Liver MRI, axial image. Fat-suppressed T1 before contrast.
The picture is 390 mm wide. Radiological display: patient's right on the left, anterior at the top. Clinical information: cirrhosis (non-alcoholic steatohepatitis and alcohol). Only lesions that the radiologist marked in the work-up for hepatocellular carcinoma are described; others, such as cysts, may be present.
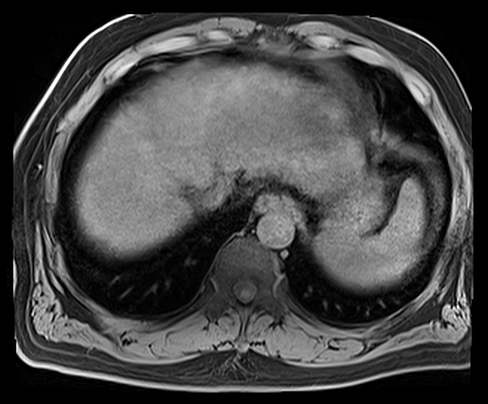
{"findings": "A 15 mm segment 8 lesion is seen. It is mildly hyperintense on pre-contrast T1. It is cut away from its widest part here.", "impression": "With all sequences, the radiologist's category is LI-RADS LR-3. The radiologist's working diagnosis was a dysplastic nodule."}